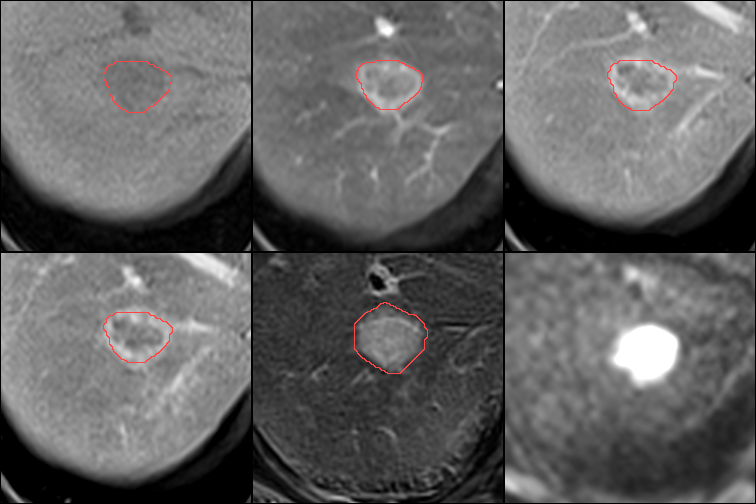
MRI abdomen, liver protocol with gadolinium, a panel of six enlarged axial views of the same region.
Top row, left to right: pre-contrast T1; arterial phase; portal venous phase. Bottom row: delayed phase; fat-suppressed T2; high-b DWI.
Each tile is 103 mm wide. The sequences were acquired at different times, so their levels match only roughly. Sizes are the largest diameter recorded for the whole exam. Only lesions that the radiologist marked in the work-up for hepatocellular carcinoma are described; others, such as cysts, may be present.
FINDINGS: A mass of 30 mm in segment 7 is seen. It has low signal on pre-contrast T1. It is hyperenhancing in the arterial phase. It shows subtle washout in the portal venous phase and has an enhancing capsule. It shows washout in the delayed phase. It is hyperintense on T2.
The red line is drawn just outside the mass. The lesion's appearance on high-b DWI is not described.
Conclusion: 30 mm segment 7 mass. LR-5 (definitely HCC). Biopsy: poorly differentiated hepatocellular carcinoma.